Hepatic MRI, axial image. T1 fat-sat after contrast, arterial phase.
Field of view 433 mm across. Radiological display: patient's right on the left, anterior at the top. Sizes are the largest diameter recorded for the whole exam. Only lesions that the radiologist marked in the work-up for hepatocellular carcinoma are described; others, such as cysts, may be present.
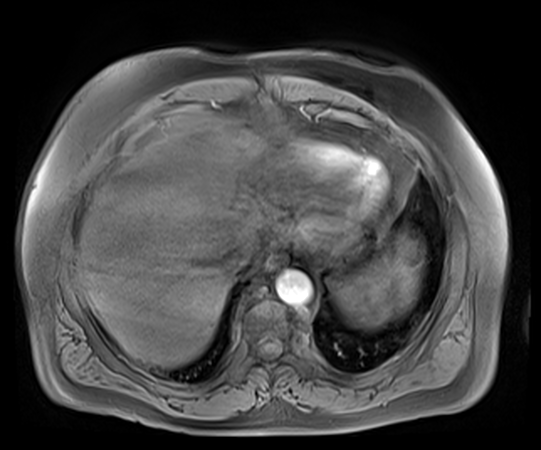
IMPRESSION: This patient had no HCC. The liver is cirrhotic.